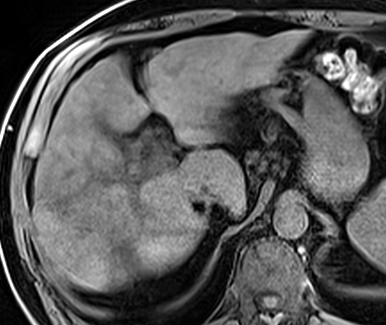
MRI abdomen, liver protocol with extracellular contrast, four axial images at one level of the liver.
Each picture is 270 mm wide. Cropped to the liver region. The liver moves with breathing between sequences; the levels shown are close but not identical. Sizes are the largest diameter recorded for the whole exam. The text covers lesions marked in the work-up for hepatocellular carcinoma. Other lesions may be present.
(1/4) Unenhanced T1 fat-sat.
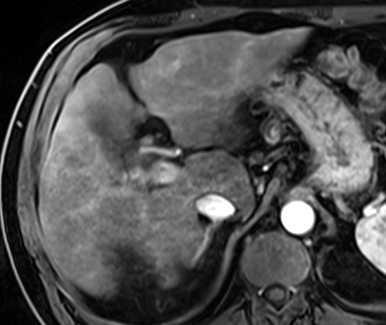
(2/4) T1 fat-sat after contrast, arterial phase.
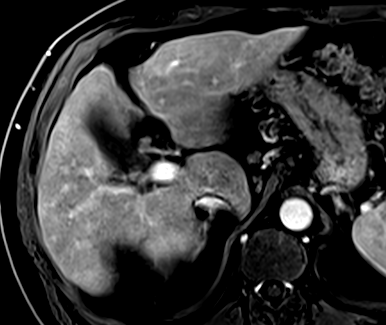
(3/4) Fat-suppressed T1, portal venous phase.
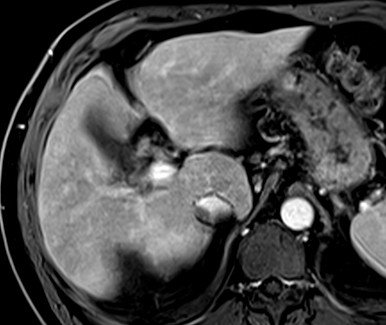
(4/4) T1 fat-sat after contrast, delayed phase.
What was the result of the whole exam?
No hepatocellular carcinoma was diagnosed in this patient. Known cirrhosis.